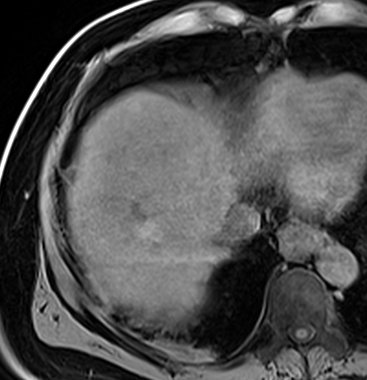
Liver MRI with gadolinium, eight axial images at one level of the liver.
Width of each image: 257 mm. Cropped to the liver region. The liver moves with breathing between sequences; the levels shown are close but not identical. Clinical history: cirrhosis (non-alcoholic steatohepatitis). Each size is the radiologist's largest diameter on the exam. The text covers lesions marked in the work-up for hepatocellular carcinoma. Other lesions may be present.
(1/8) Pre-contrast T1 with fat suppression. A 26 mm segment 8 nodule has high signal on pre-contrast T1.
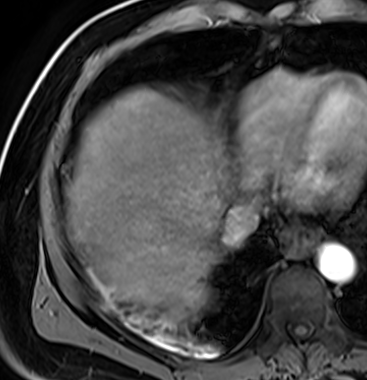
(2/8) First of three arterial acquisitions.
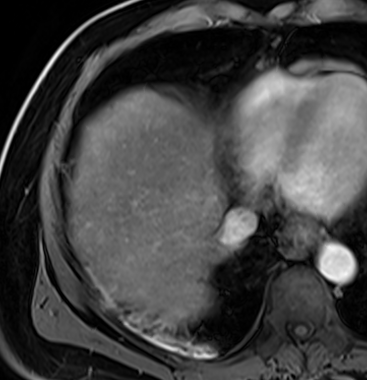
(3/8) Second of three arterial acquisitions.
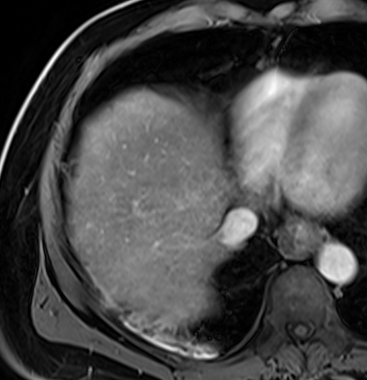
(4/8) Third of three arterial acquisitions. The nodule has nearly the same signal as the liver in the arterial phase.
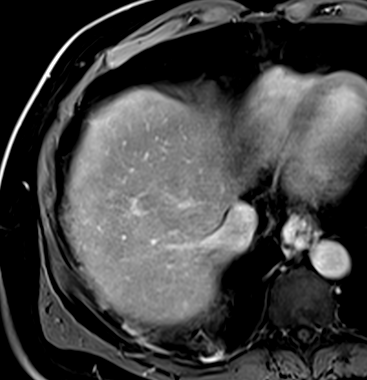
(5/8) T1 fat-sat after contrast, portal venous phase. The nodule does not wash out in the portal venous phase and shows no capsule.
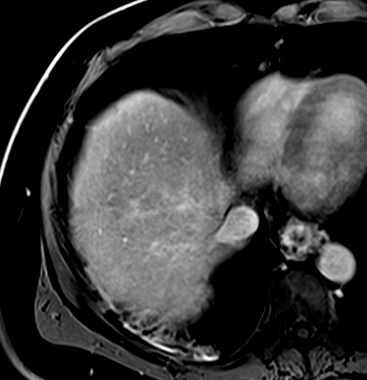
(6/8) Delayed phase T1 with fat suppression. The nodule cannot be told from the liver in the delayed phase.
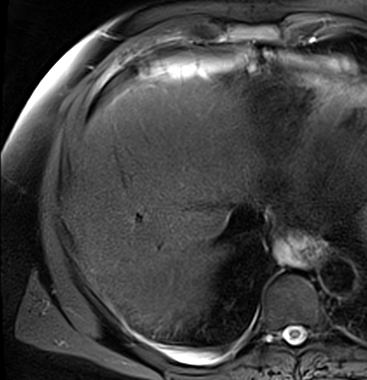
(7/8) T2 with fat suppression. The nodule has no correlate on T2.
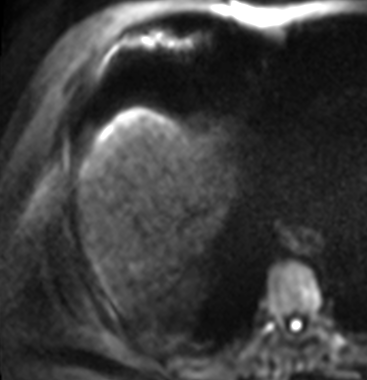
(8/8) DWI at high b-value (b = 800). The nodule has no correlate on high b-value diffusion.
{"findings": "Arterial phase hyperenhancement was recorded for this lesion but is not obvious on these images. It is cut away from its widest part on these views.", "impression": "26 mm segment 8 nodule. LI-RADS category LR-3 (intermediate probability of malignancy). The major features alone would give LR-4; the radiologist chose one step lower. Recorded as a presumed dysplastic nodule; not diagnosed as HCC."}